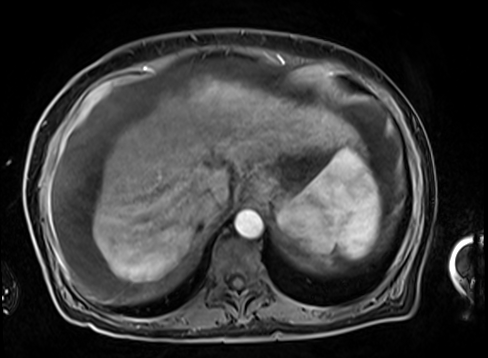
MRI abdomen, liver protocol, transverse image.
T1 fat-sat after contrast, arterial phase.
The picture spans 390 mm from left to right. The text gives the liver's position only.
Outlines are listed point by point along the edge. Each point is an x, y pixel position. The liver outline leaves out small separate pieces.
The liver's border passes through 211,79 242,80 254,83 281,93 296,101 304,102 324,113 338,118 352,130 355,135 355,153 303,151 284,160 270,162 260,161 251,165 242,166 232,175 230,180 231,187 228,209 208,228 194,249 180,264 157,280 127,280 119,276 109,267 109,264 95,243 95,205 107,155 112,145 124,133 155,111 169,97 187,94 195,85 202,81.